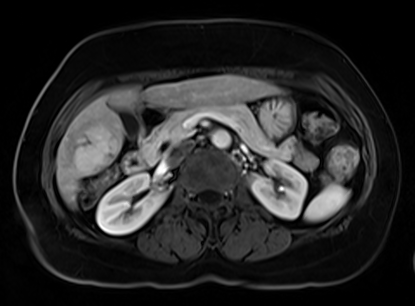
Hepatic MRI, transverse image.
T1 fat-sat after contrast, arterial phase.
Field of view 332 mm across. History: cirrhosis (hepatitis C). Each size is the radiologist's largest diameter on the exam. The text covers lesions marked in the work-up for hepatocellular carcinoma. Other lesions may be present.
{"findings": "This image shows a 4.7 cm observation in segment V. It is hyperenhancing in the arterial phase."}